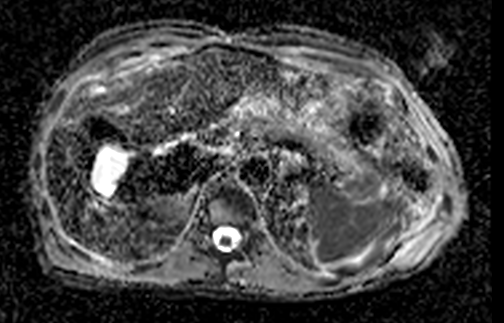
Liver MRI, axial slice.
Apparent diffusion coefficient map.
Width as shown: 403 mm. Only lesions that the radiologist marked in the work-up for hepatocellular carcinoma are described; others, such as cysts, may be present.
Reading: There is a mass of 35 mm in segment 7. It is bright on the ADC map. This slice passes off its center.
Conclusion: With all sequences, the radiologist's category is LI-RADS LR-5. Biopsy showed well differentiated hepatocellular carcinoma.